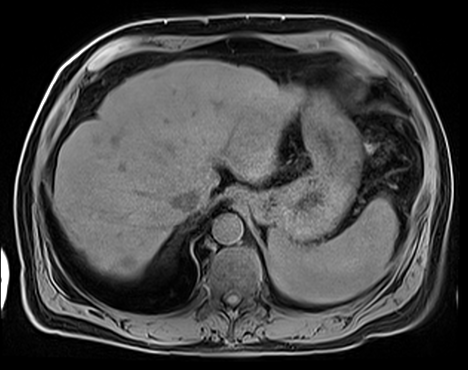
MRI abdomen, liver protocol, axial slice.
Fat-suppressed T1 before contrast.
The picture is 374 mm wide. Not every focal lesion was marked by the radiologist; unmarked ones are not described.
Reading: 1.2 cm observation in segment 8. It is darker than the liver on pre-contrast T1. A 1.5 cm segment 7 observation is seen. It is darker than the liver on pre-contrast T1.
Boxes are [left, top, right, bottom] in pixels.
Position of the observation in segment 8: [93, 135, 101, 142]. Bounding box of the observation in segment 7: [121, 256, 137, 269].
Summary: Whole exam. The observation in segment 8: LR-2, hemangioma. The observation in segment 7: LR-2, hemangioma.